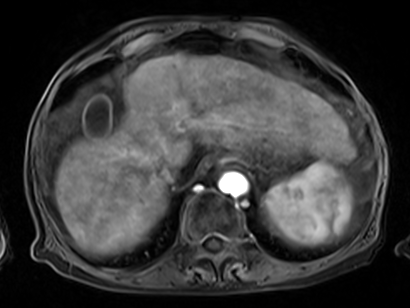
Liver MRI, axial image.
Fat-suppressed T1, arterial phase.
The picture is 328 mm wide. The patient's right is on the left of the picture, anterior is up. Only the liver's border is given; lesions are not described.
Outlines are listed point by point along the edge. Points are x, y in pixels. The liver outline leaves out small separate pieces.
The liver's border passes through (180, 56) (220, 59) (229, 63) (245, 66) (252, 70) (263, 72) (313, 95) (322, 101) (339, 118) (354, 153) (352, 156) (346, 158) (331, 157) (304, 151) (288, 154) (264, 145) (242, 146) (223, 142) (205, 142) (200, 140) (193, 133) (188, 138) (189, 149) (186, 156) (175, 168) (174, 172) (170, 174) (167, 170) (167, 165) (163, 163) (157, 170) (156, 176) (164, 183) (163, 188) (165, 201) (162, 209) (140, 237) (126, 245) (108, 251) (96, 250) (88, 247) (77, 239) (68, 225) (59, 201) (59, 186) (64, 164) (68, 156) (74, 150) (84, 146) (100, 146) (111, 142) (122, 132) (126, 125) (128, 114) (127, 85) (135, 73) (144, 65) (155, 60).